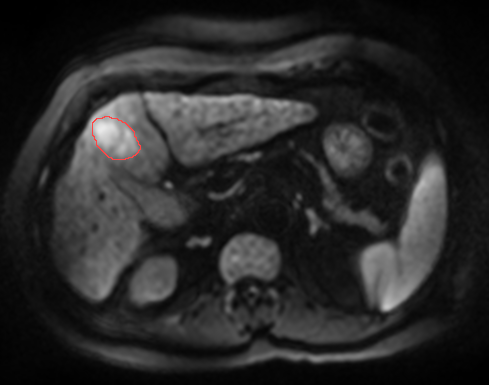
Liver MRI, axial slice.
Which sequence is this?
DWI at high b-value, b800.
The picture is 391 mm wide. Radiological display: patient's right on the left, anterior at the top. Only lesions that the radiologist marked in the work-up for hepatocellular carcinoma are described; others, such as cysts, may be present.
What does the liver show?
A 45 mm segment 4 observation is seen. It is hyperintense on high b-value diffusion.
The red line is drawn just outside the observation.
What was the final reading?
Reading of the full exam: LR-5, definitely HCC. Diagnosed as hepatocellular carcinoma on imaging.